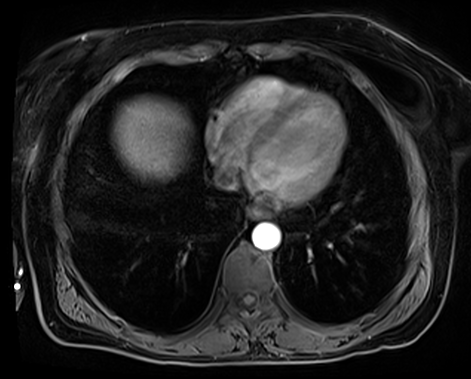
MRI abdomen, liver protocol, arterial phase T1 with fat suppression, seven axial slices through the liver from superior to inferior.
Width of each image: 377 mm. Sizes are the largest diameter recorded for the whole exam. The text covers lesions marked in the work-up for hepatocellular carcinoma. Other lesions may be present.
1.
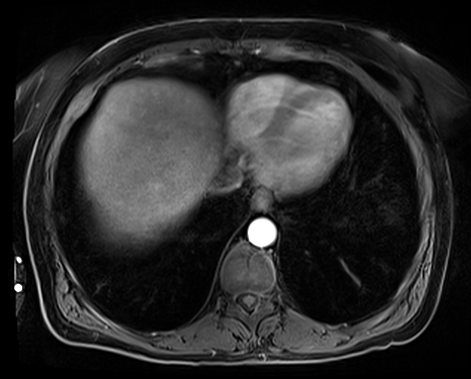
2.
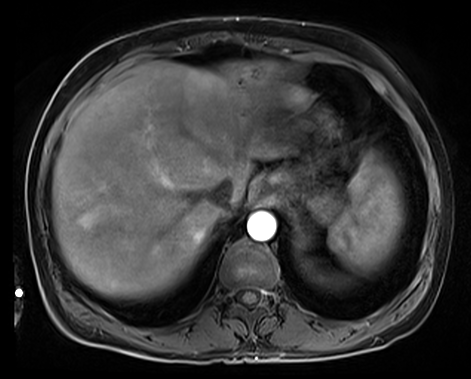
3.
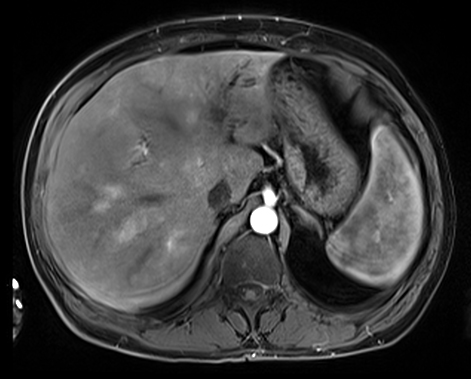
4.
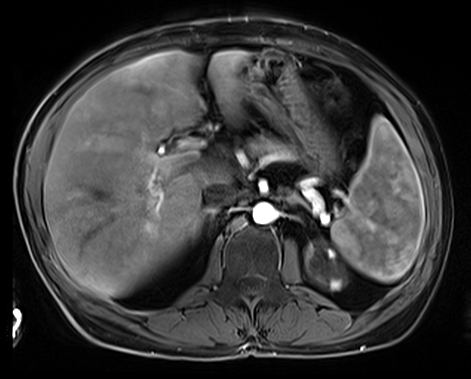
5.
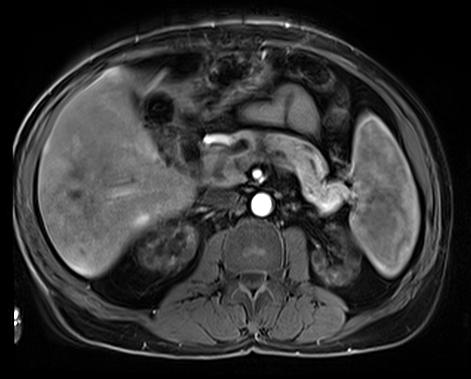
6.
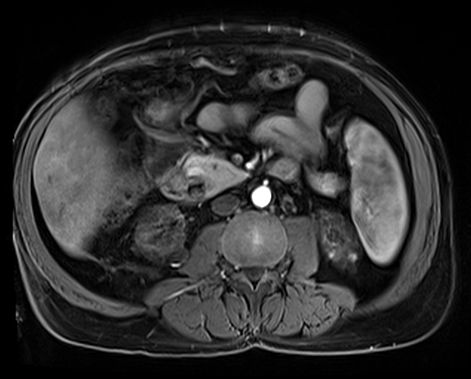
7.
{"impression": "No hepatocellular carcinoma was diagnosed in this patient. Chronic liver disease without cirrhosis."}